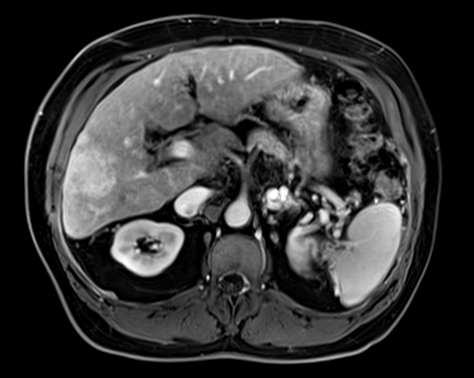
MRI of the liver, transverse image.
Fat-suppressed T1, portal venous phase.
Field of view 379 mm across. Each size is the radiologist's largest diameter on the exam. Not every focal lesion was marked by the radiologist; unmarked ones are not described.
- Findings: A 6.3 cm mass in segments 5, 6, 7 and 8 is seen. It stays brighter than the liver in the portal venous phase (no washout) and has no enhancing capsule.
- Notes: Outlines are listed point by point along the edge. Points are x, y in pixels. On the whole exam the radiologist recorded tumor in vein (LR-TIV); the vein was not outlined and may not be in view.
- Position: Outline of the mass: 83,133 87,133 95,145 110,156 114,184 108,192 99,196 87,196 82,192 65,193 72,155 77,139.
- Impression: Biopsy: hepatocellular carcinoma.